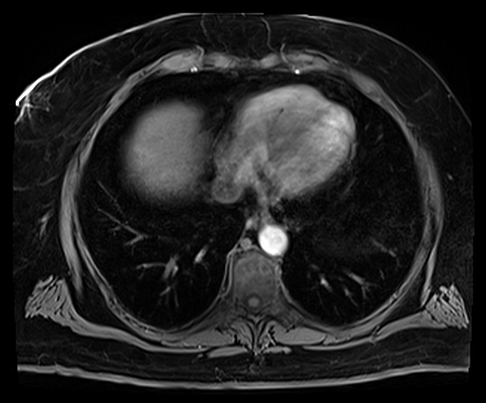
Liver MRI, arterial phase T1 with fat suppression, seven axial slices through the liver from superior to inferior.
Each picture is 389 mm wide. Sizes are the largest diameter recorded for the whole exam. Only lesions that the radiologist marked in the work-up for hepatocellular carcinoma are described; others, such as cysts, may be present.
Image 1 of 7
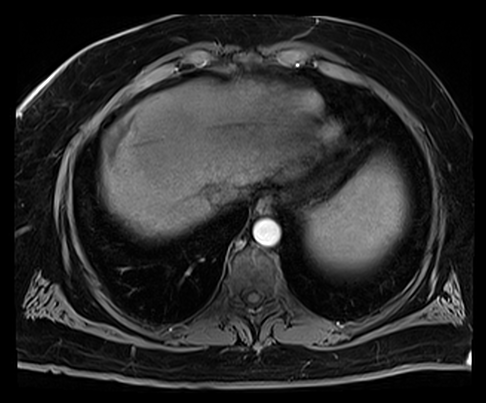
Image 2 of 7
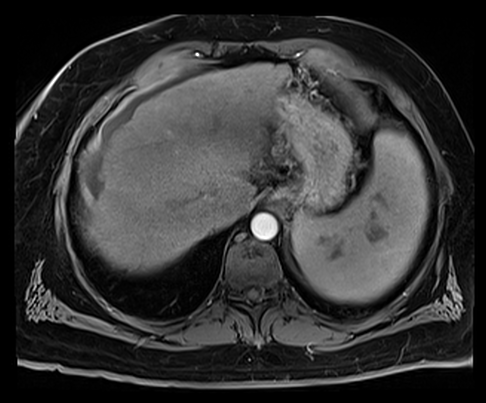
Image 3 of 7
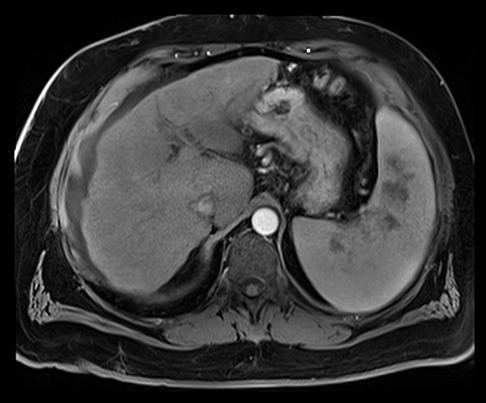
Image 4 of 7
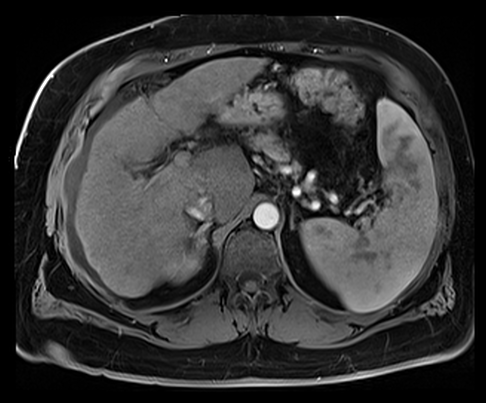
Image 5 of 7
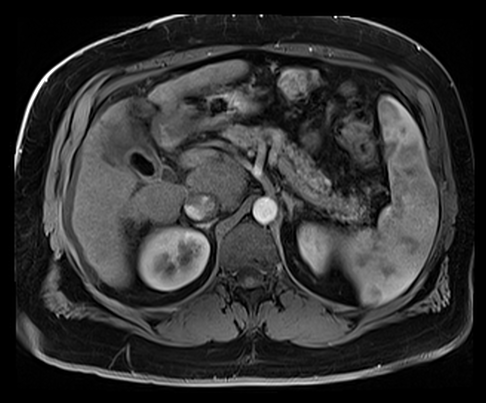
Image 6 of 7
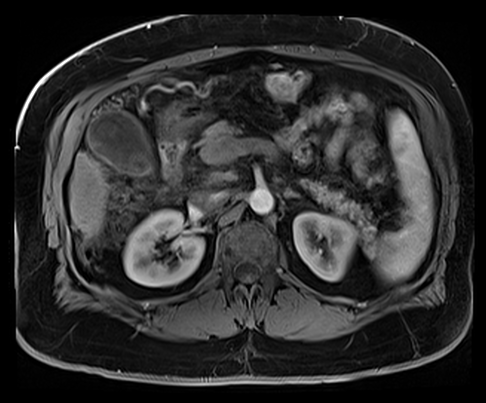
Image 7 of 7
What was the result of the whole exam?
No HCC was found on this exam. The liver is cirrhotic.